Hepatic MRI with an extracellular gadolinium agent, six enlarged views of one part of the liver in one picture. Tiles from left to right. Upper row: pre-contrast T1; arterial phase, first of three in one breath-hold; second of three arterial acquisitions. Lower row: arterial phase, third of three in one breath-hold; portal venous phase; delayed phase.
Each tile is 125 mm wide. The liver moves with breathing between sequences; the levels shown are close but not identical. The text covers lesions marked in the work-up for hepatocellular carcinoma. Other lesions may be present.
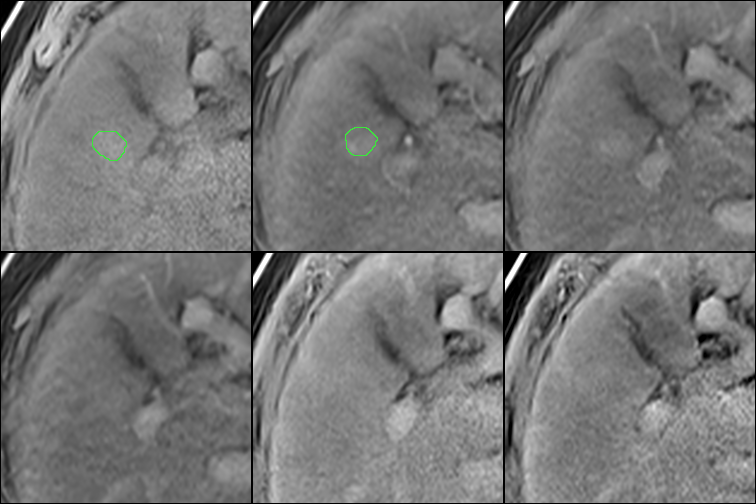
Description: An 18 mm segment 5 observation is seen. It has high signal on pre-contrast T1. It is hyperintense in the arterial phase. It has no correlate in the portal venous phase or in the delayed phase.
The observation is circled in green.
IMPRESSION: 18 mm segment 5 observation. LR-3, intermediate probability of malignancy. Tissue diagnosis: well differentiated HCC.